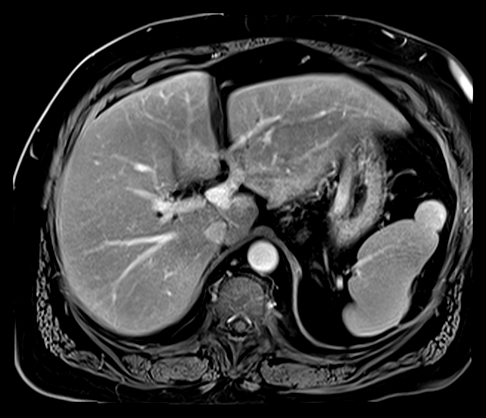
Hepatic MRI, axial image.
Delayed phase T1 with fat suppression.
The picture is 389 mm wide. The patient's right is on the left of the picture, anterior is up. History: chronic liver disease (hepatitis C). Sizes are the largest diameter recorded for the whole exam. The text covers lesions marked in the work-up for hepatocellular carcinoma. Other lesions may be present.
No HCC was found on this exam.